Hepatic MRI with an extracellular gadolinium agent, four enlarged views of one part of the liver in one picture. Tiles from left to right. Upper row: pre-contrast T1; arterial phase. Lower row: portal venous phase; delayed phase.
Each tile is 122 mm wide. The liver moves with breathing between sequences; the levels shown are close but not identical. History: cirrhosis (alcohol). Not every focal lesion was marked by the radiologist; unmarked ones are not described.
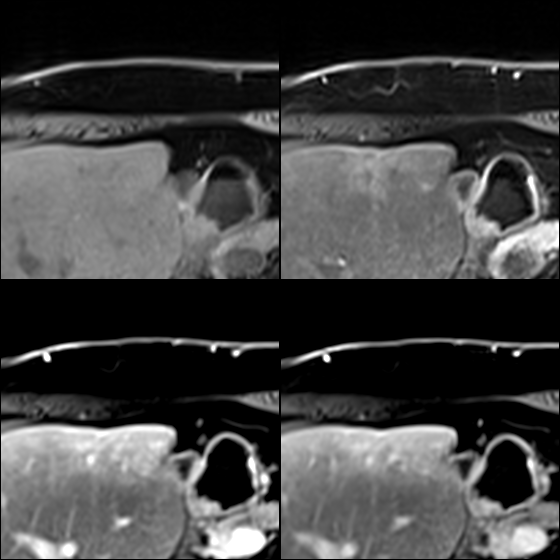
{"impression": "This patient had no HCC."}